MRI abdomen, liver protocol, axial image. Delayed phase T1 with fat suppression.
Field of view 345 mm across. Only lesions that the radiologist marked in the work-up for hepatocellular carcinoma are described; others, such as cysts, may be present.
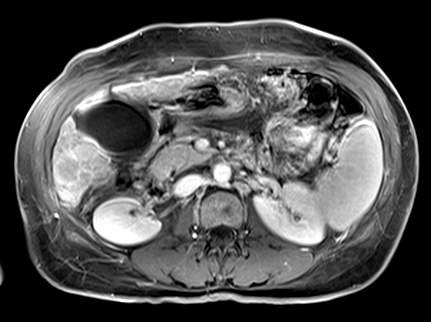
- Findings: This image shows a 21 mm segment 6 lesion. It shows subtle washout in the delayed phase. An 18 mm lesion in segment 6 is seen. It has nearly the same signal as the liver in the delayed phase and has no enhancing capsule. The radiologist also recorded washout in the delayed phase, which is at most subtle on this image.
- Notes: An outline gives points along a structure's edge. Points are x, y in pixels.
- Position: The outline of the 21 mm lesion in segment 6 runs through 61,159 75,159 78,161 78,174 74,181 63,181 56,175 56,165. Outline of the 18 mm lesion in segment 6: 87,139 92,140 98,148 96,154 92,158 85,158 79,152 79,146.